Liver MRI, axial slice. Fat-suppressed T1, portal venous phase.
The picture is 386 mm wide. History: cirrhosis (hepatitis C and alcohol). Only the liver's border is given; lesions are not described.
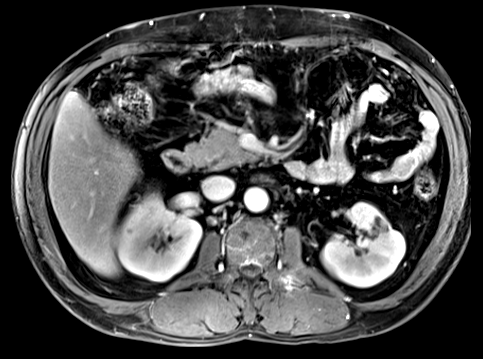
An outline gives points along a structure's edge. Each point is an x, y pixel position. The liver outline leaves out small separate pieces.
Liver outline: 70,94 77,96 84,104 101,134 128,154 136,170 136,177 132,187 119,200 113,215 113,251 118,267 115,274 99,271 81,255 67,234 54,200 54,194 51,186 54,135 65,100.